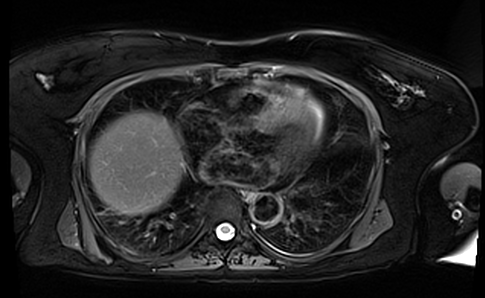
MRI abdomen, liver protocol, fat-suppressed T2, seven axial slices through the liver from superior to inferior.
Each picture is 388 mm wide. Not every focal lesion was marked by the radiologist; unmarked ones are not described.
(1/7)
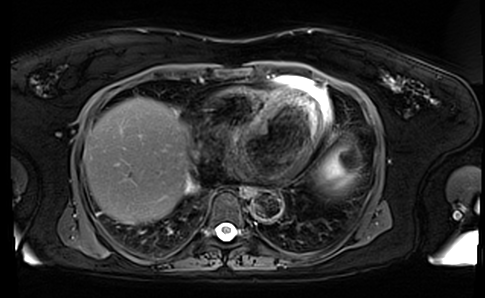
(2/7)
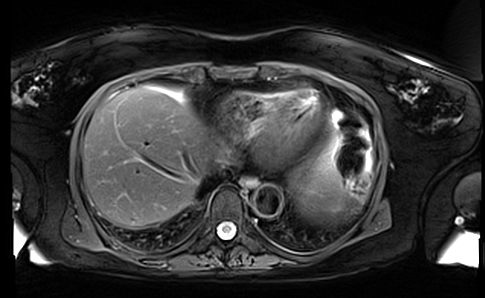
(3/7)
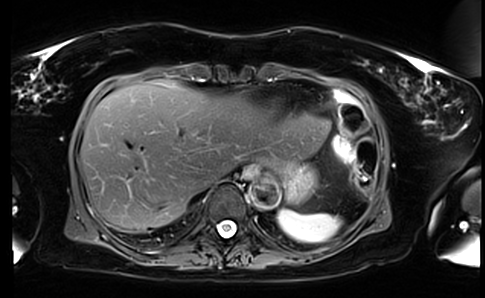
(4/7)
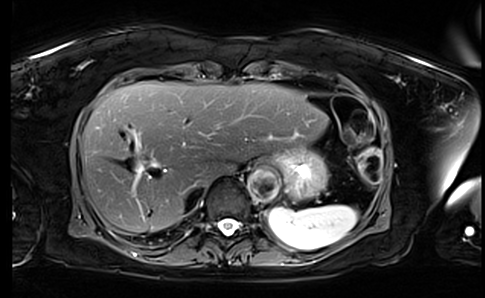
(5/7)
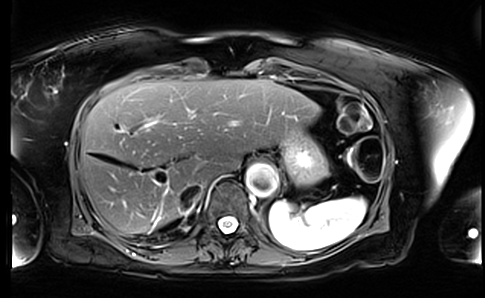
(6/7)
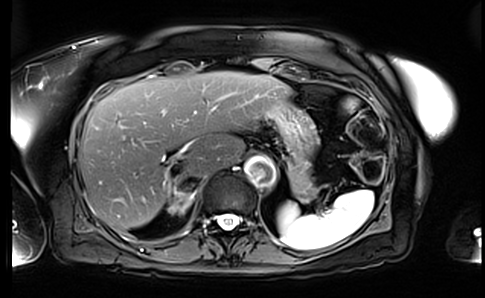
(7/7)
Conclusion: This patient had no HCC. Chronic liver disease without cirrhosis.